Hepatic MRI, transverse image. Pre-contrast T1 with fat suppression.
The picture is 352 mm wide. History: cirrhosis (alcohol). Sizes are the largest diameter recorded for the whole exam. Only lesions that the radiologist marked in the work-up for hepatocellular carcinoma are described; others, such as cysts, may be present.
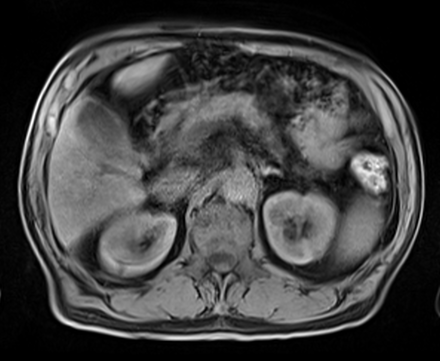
30 mm segment V lesion. It is about isointense to the liver on pre-contrast T1. It is cut away from its widest part here.
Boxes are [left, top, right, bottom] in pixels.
The lesion lies within [71, 178, 91, 199]. On the whole exam it was read as LI-RADS category LR-5 (definitely HCC). Diagnosed as hepatocellular carcinoma on imaging.